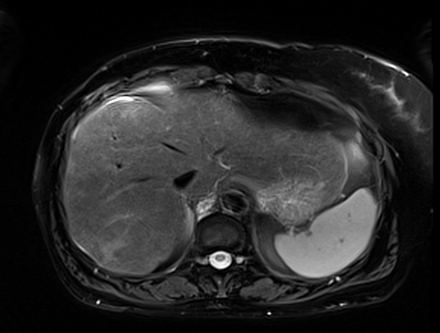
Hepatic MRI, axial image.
T2 with fat suppression.
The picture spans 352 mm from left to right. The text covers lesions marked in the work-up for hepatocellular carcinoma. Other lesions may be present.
Findings: Observation of 30 mm in segment 7. It is mildly hyperintense on T2.
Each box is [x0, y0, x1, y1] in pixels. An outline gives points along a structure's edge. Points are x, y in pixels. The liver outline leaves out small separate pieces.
Bounding box of the observation: [104, 230, 123, 258].
IMPRESSION: On the whole exam it was read as LR-5, definitely HCC. HCC by imaging criteria.
The liver's border passes through 198,96 213,96 224,99 258,127 291,128 331,136 338,143 344,161 344,177 338,191 331,201 327,202 326,185 316,176 296,173 283,176 272,182 264,182 244,173 234,173 215,190 203,196 188,196 186,191 197,176 198,170 187,170 175,176 172,180 173,190 179,195 184,210 181,235 173,248 158,263 142,271 113,268 103,263 77,242 70,223 69,206 67,204 67,173 77,131 101,109 116,101 142,101 161,112 166,112 181,100.